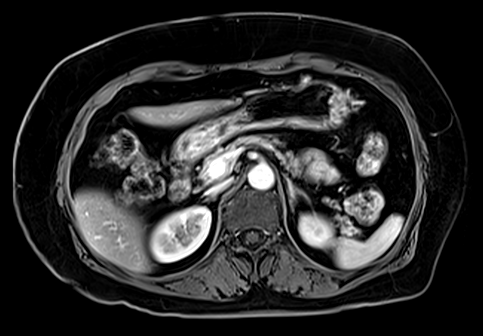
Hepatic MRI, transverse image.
Fat-suppressed T1, portal venous phase.
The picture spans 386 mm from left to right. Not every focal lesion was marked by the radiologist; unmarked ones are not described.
IMPRESSION: No HCC was found on this exam. No cirrhosis was recorded.
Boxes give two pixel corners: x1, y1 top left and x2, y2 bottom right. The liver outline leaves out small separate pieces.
The liver lies within x1=77 y1=191 x2=148 y2=269. A separate part of the liver in this plane: x1=132 y1=102 x2=228 y2=123.